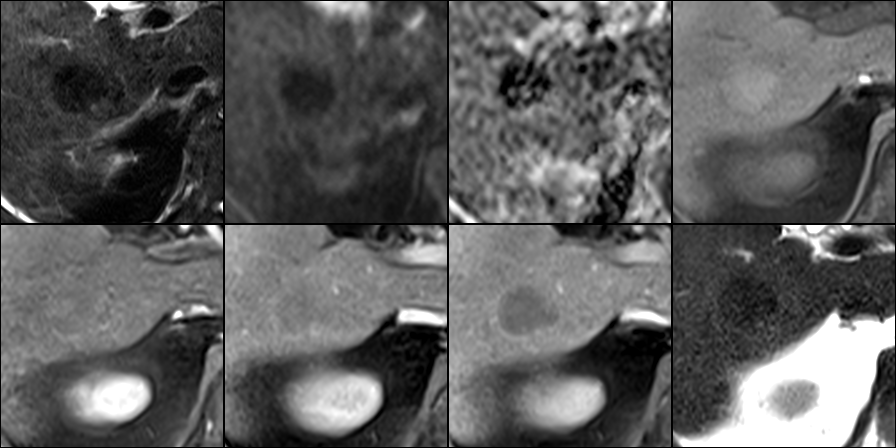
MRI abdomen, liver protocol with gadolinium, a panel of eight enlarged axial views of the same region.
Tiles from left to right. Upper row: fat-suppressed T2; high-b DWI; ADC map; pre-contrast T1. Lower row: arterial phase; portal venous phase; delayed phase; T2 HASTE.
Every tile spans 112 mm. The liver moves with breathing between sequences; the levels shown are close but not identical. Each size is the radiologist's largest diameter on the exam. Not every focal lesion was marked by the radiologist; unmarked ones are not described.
There is a 34 mm lesion in segment 5. It is darker than the liver on T2. It can be seen on high b-value diffusion. It is visible on the ADC map. It has high signal on pre-contrast T1. It has nearly the same signal as the liver in the arterial phase. It washes out in the portal venous phase. It washes out in the delayed phase. The radiologist also recorded an enhancing capsule. Arterial phase hyperenhancement was recorded for this lesion but is not obvious on these views.
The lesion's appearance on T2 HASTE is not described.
Further features on the exam: nodule-in-nodule architecture and fat in the lesion. LR-5, definitely HCC. Biopsy: well differentiated hepatocellular carcinoma.